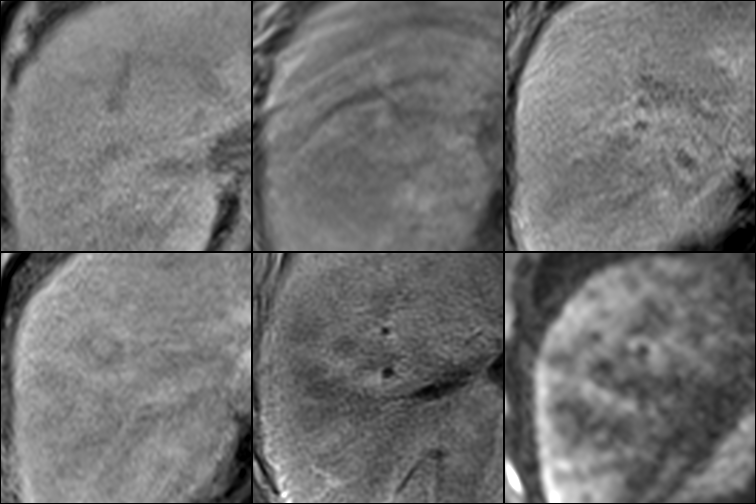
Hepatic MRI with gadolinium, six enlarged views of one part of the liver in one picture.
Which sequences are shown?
Top row, left to right: pre-contrast T1; arterial phase; portal venous phase. Bottom row: delayed phase; fat-suppressed T2; high-b DWI.
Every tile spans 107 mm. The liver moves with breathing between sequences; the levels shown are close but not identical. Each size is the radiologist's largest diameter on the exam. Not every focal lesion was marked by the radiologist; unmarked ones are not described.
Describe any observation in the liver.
No HCC was found on this exam. Background: cirrhosis.